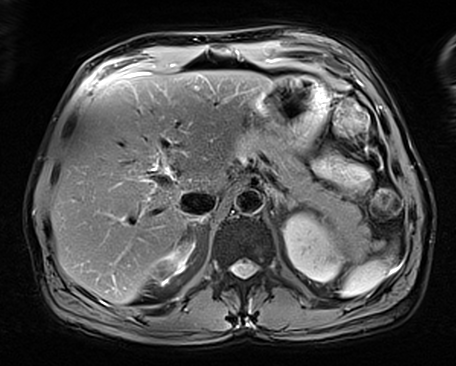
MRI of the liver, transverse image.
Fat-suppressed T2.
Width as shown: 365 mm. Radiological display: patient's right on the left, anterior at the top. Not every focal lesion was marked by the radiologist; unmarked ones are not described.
- Impression: This patient had no HCC. No cirrhosis was recorded.
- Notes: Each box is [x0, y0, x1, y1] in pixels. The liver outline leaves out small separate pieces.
The liver lies within [52, 72, 273, 301].